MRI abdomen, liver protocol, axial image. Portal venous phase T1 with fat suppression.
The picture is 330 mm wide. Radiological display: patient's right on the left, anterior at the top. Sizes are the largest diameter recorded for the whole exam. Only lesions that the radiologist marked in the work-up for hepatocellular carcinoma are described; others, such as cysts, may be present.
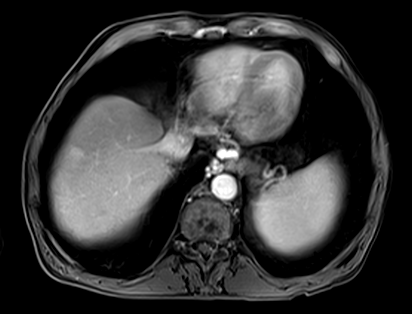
{"findings": "There is a lesion of 1.2 cm in segment VII. It remains hyperintense to the liver in the portal venous phase without washout and has no enhancing capsule."}